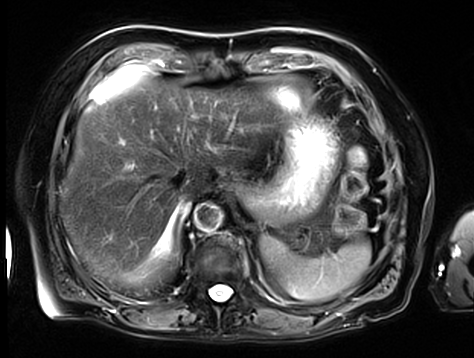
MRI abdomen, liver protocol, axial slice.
T2 with fat suppression.
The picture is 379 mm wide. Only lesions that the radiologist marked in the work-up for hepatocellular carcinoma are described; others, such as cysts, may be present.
Conclusion: No HCC was found on this exam. Known cirrhosis.